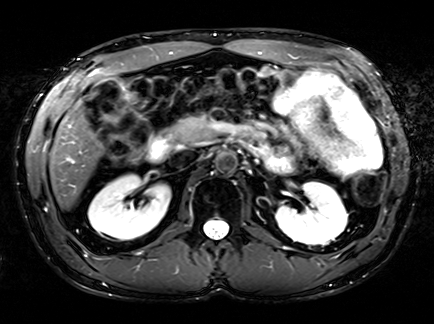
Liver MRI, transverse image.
T2 fat-sat.
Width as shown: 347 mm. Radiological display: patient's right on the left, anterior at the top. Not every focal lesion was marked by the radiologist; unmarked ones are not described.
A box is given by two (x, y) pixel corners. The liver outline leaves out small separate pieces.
Bounding box of the liver: (51, 103)-(98, 208).